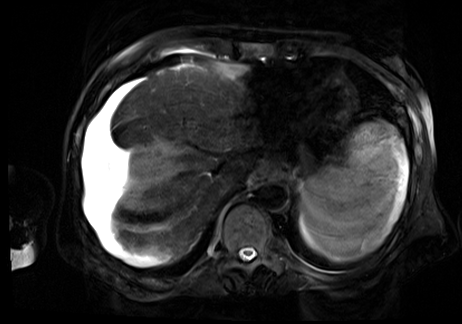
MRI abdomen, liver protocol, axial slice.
Fat-suppressed T2.
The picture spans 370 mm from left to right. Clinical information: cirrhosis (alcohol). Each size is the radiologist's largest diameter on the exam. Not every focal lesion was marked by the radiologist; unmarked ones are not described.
No HCC was found on this exam.